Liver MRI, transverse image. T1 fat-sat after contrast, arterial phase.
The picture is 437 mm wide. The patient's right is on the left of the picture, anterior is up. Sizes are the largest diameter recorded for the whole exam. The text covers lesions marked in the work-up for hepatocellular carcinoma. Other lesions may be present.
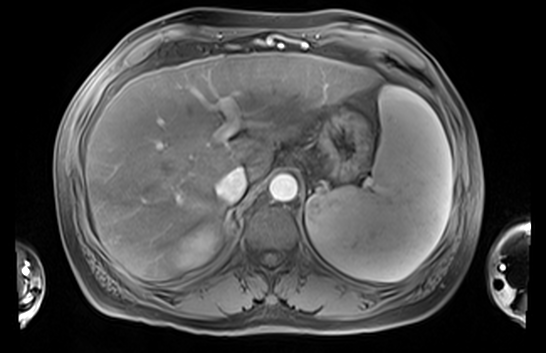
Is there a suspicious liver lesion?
Lesion of 13 mm in segment VII. It is brighter than the liver in the arterial phase.
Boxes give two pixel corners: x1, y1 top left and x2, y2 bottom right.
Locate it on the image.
The lesion lies within x1=108 y1=234 x2=118 y2=244.
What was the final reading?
Reading of the full exam: LR-5, definitely HCC. Diagnosed as hepatocellular carcinoma on imaging.